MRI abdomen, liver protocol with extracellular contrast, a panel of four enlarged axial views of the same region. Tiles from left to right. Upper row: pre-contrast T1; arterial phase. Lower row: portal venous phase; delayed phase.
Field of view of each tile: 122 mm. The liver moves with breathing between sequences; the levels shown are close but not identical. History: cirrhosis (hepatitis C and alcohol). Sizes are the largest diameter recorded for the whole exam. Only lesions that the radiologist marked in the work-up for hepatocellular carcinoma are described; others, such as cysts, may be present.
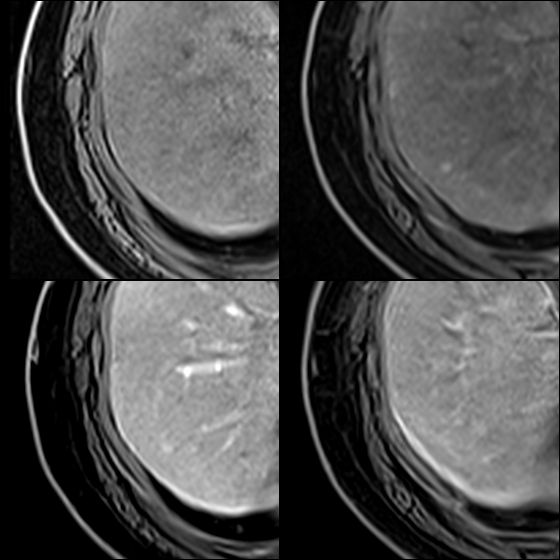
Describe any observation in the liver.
This image shows a 6 mm segment 6 nodule. It is hyperenhancing in the arterial phase. It remains hyperintense to the liver in the portal venous phase without washout and shows no capsule. It cannot be told from the liver on pre-contrast T1 or in the delayed phase.
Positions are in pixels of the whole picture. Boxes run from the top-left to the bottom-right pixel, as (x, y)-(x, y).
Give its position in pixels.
On the portal venous phase tile, the nodule lies within (161, 442)-(171, 452).
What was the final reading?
6 mm nodule in segment 6. Major features: arterial phase hyperenhancement. LR-4 (probably HCC). The major features alone give LR-3; ancillary features allow a step up to LR-4. The radiologist's working diagnosis was a dysplastic nodule.